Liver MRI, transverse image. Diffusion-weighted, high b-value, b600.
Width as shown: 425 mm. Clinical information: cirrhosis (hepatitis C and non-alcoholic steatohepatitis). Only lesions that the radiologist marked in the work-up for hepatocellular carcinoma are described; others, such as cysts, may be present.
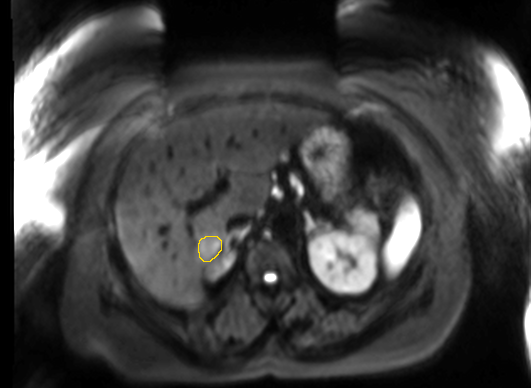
FINDINGS: There is a 30 mm lesion in segment 7. It is brighter than the liver on high b-value diffusion. It is cut away from its widest part here.
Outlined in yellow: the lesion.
Impression: Reading of the full exam: LR-5, definitely HCC. Tissue diagnosis: well differentiated HCC.